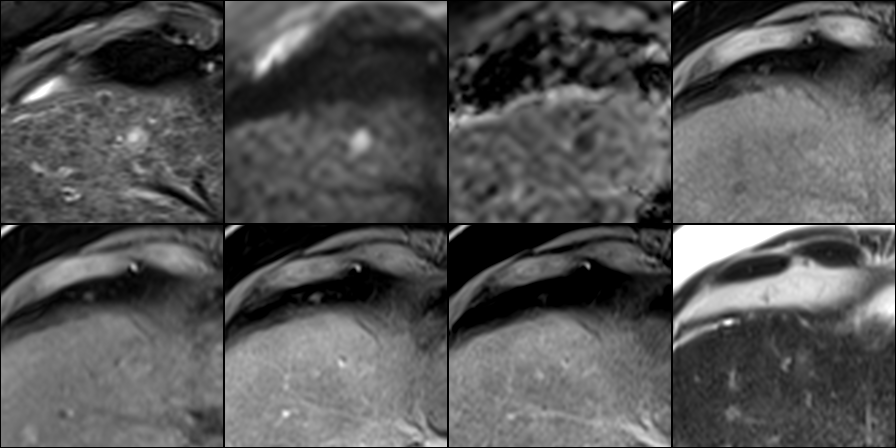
MRI of the liver with extracellular contrast, a panel of eight enlarged axial views of the same region.
Top row, left to right: fat-suppressed T2; high-b DWI; ADC map; pre-contrast T1. Bottom row: arterial phase; portal venous phase; delayed phase; T2 HASTE.
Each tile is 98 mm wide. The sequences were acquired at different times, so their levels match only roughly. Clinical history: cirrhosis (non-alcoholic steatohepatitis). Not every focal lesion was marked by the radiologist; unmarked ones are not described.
Description: This image shows a 12 mm segment 4 nodule. It is brighter than the liver on T2. It has high signal on high b-value diffusion. It is dark on the ADC map. It has low signal on pre-contrast T1. It shows faint arterial phase hyperenhancement. It has nearly the same signal as the liver in the portal venous phase. It is about isointense to the liver in the delayed phase and has an enhancing capsule. Washout was recorded for this lesion and is subtle at most on these views. It restricts diffusion: bright at high b-value and dark on the ADC map.
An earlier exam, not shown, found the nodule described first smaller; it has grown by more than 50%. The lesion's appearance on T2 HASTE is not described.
Impression: 12 mm nodule in segment 4. LR-5, definitely HCC. Diagnosed as hepatocellular carcinoma on imaging. A further nodule of 9 mm in segment 8 is also in view (LR-3, presumed dysplastic nodule).